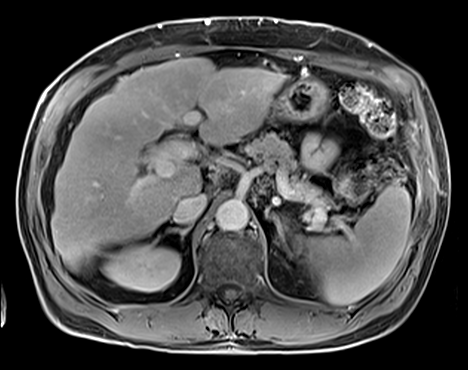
Hepatic MRI, transverse image.
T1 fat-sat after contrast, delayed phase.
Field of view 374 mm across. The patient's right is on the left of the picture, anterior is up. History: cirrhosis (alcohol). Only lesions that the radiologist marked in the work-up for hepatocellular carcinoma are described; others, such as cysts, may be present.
This image shows an observation of 16 mm in segment 3. It does not wash out in the delayed phase and has no enhancing capsule.